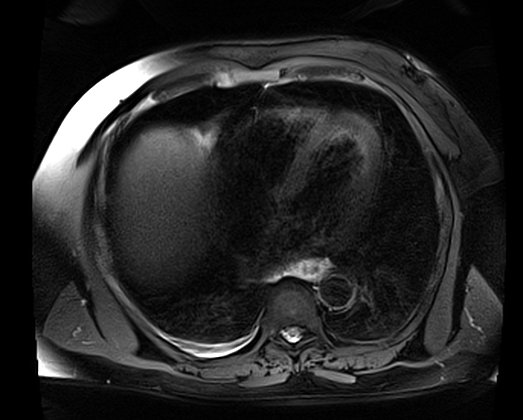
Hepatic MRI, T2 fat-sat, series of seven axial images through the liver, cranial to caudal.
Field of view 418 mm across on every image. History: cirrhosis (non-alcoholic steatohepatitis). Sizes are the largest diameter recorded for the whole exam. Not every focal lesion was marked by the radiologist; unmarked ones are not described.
Image 1
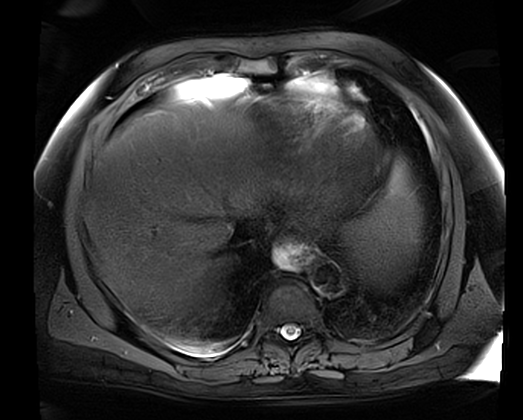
Image 2
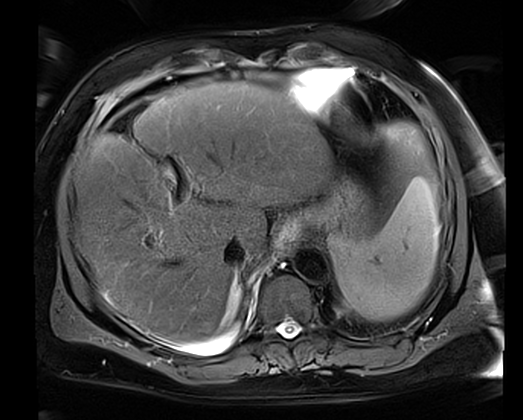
Image 3
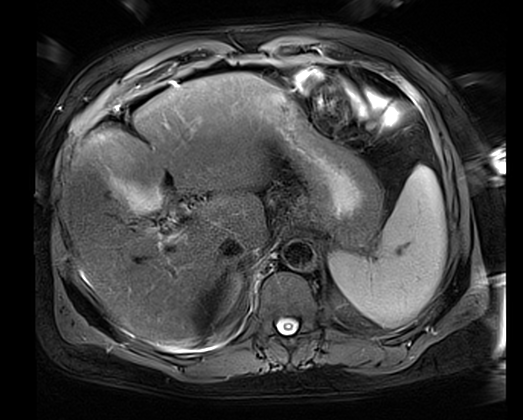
Image 4: A 32 mm mass in segment 4 is slightly brighter than the liver on T2.
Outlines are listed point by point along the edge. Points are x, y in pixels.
The outline of the mass in segment 4 runs through 110,142 119,143 133,151 139,163 139,167 135,173 128,173 121,170 110,158.
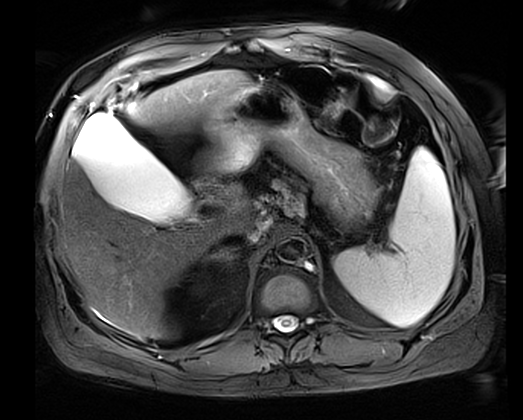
Image 5
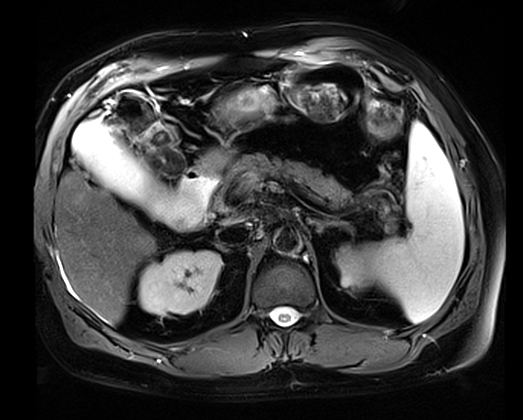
Image 6: A nodule of 18 mm in segment 5 is slightly brighter than the liver on T2. Outline of the nodule in segment 5: 76,191 86,192 89,195 89,208 86,211 76,207.
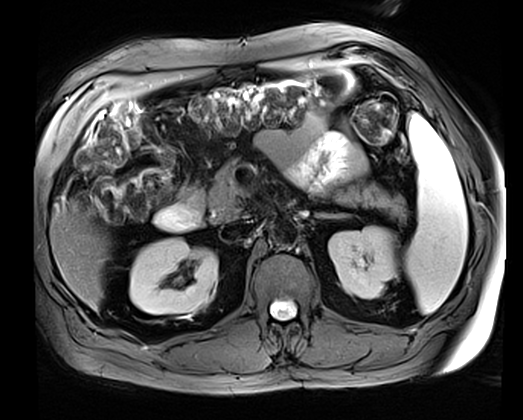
Image 7
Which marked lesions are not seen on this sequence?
The nodule in segment 2 cannot be told from the liver on T2. The 26 mm segment 8 nodule has no correlate on T2. The 21 mm segment 6 nodule has no correlate on T2.
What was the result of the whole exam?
Five lesions marked on this exam: nodule of 26 mm in segment 8, LR-3, presumed dysplastic nodule; 18 mm nodule in segment 5, LR-4, presumed dysplastic nodule; 32 mm segment 4 mass, LR-5, HCC by imaging; nodule in segment 2, LR-4, presumed dysplastic nodule; nodule of 21 mm in segment 6, LR-3, presumed dysplastic nodule. Recorded pattern: single tumor; Barcelona criteria: early stage. The radiologist recorded moderate cirrhotic distortion and varices as a sign of portal hypertension.